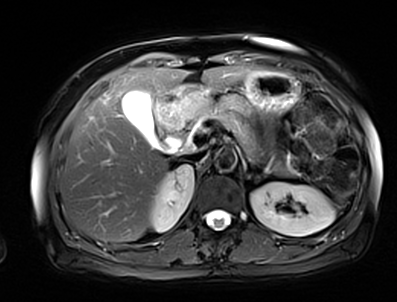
MRI of the liver, transverse image.
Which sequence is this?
T2 with fat suppression.
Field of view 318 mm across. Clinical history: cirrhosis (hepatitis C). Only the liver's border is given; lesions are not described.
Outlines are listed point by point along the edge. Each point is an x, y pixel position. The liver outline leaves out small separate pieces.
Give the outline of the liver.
The outline of the liver runs through (146, 70) (176, 70) (179, 72) (191, 72) (182, 77) (177, 83) (162, 91) (127, 88) (117, 98) (117, 107) (122, 118) (146, 147) (155, 151) (163, 158) (166, 162) (166, 171) (158, 182) (152, 197) (151, 218) (148, 226) (133, 239) (100, 237) (83, 229) (76, 222) (71, 214) (63, 192) (63, 184) (68, 176) (69, 170) (69, 150) (71, 147) (71, 139) (85, 113) (112, 84) (126, 75). A separate part of the liver in this plane: (222, 66) (250, 66) (255, 68) (251, 68) (236, 80) (228, 83) (213, 83) (204, 79) (204, 72).